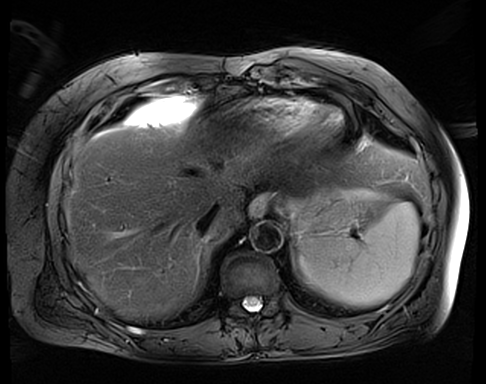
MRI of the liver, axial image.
T2 fat-sat.
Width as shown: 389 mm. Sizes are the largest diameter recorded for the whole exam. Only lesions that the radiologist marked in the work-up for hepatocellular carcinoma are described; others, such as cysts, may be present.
Summary: No hepatocellular carcinoma was diagnosed in this patient. The liver is cirrhotic.